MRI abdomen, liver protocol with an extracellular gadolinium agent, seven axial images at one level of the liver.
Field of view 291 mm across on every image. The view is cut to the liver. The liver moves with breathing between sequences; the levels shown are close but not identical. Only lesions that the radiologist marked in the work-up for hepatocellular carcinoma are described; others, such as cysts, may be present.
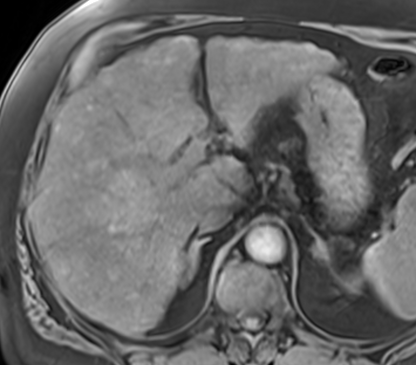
Image 1 of 7: Unenhanced T1 fat-sat. The lesion of 1.5 cm in segment 4 cannot be told from the liver on pre-contrast T1.
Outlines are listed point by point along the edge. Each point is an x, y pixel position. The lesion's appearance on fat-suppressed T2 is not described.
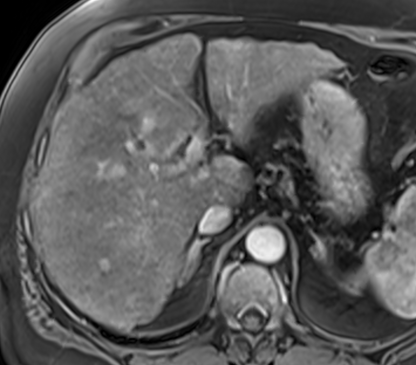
Image 2 of 7: Arterial phase T1 with fat suppression. The lesion in segment 4 enhances more than the liver in the arterial phase. The outline of the lesion in segment 4 runs through (145, 118) (151, 118) (154, 122) (151, 129) (146, 129) (143, 126) (143, 120).
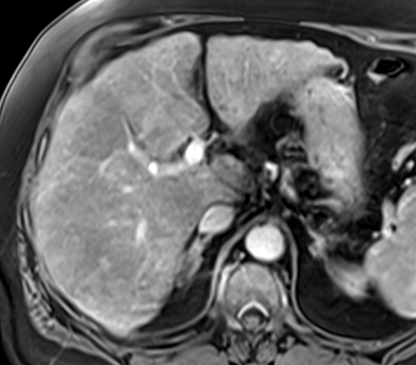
Image 3 of 7: Fat-suppressed T1, portal venous phase. The lesion in segment 4 stays brighter than the liver in the portal venous phase (no washout) and has no enhancing capsule. Outline of the lesion in segment 4: (146, 119) (154, 125) (150, 131) (144, 129) (143, 124).
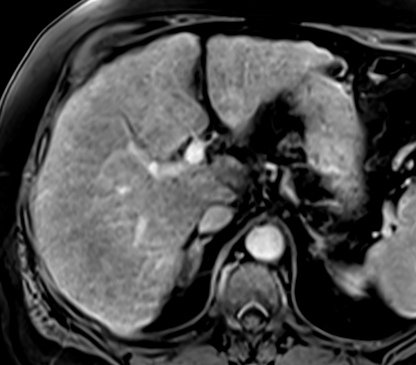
Image 4 of 7: Fat-suppressed T1, delayed phase. The lesion in segment 4 has nearly the same signal as the liver in the delayed phase. Outline of the lesion in segment 4: (146, 120) (151, 123) (150, 131) (145, 131) (143, 129) (142, 123).
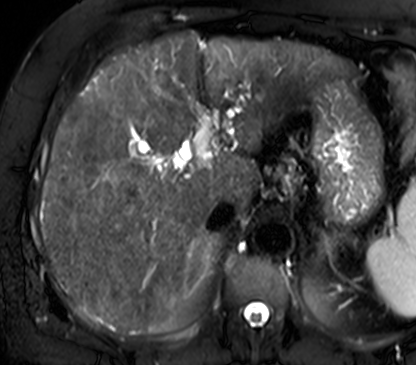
Image 5 of 7: T2 fat-sat.
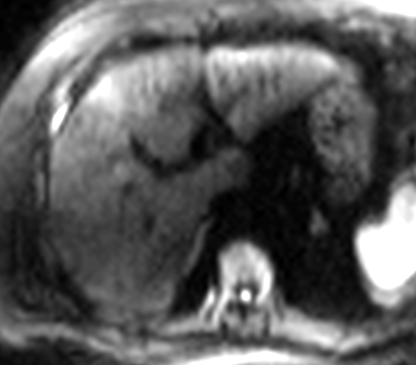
Image 6 of 7: DWI at high b-value (b = 800). The lesion in segment 4 is not visible on high b-value diffusion.
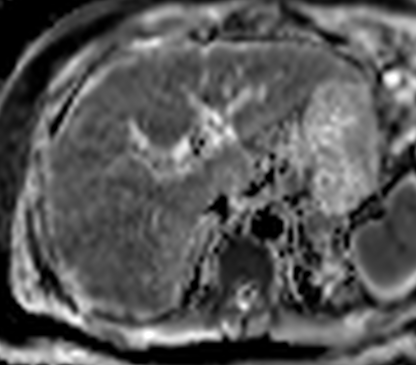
Image 7 of 7: ADC map. The lesion in segment 4 cannot be told from the liver on the ADC map.
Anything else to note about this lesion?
Washout in the delayed phase was recorded for this lesion and is subtle at most on these images. There is no restricted diffusion. It is cut away from its widest part on these views.
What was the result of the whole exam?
1.5 cm lesion in segment 4. LR-4, probably HCC. The major features alone would give LR-5; the radiologist chose one step lower. Recorded as a presumed dysplastic nodule; not diagnosed as HCC. Also in view: a 1.4 cm lesion in segment 5 (LR-5, HCC by imaging). A further 1.1 cm segment 7 lesion is also in view (LR-3, presumed dysplastic nodule).